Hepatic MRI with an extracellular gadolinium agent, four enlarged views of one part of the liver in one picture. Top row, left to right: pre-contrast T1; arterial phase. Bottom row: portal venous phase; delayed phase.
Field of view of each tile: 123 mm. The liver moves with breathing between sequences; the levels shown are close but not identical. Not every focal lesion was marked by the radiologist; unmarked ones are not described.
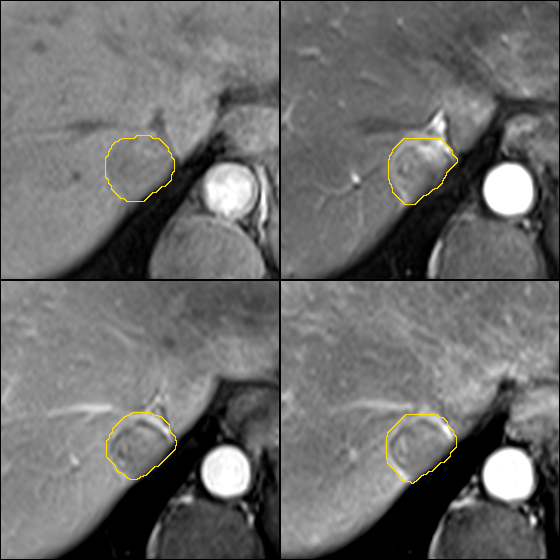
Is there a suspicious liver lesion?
This image shows a 32 mm segment VII mass. It has low signal on pre-contrast T1. It is hyperenhancing in the arterial phase. It shows washout in the portal venous phase. It washes out in the delayed phase and has an enhancing capsule.
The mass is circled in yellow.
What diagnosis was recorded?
32 mm segment VII mass. Major LI-RADS features recorded: arterial phase hyperenhancement, washout and an enhancing capsule. LR-5, definitely HCC. Biopsy: moderately differentiated hepatocellular carcinoma.